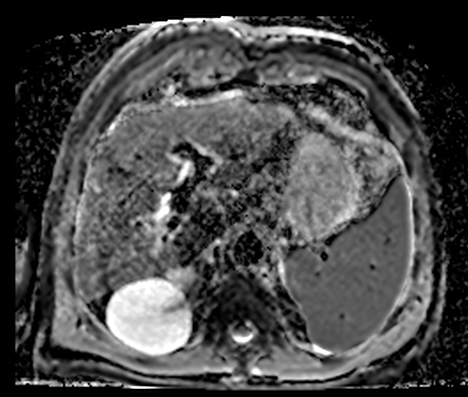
MRI abdomen, liver protocol, transverse image.
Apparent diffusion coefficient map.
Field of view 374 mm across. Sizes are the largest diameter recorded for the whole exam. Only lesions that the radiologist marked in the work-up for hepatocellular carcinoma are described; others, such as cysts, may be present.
Summary: No hepatocellular carcinoma was diagnosed in this patient. Known cirrhosis.